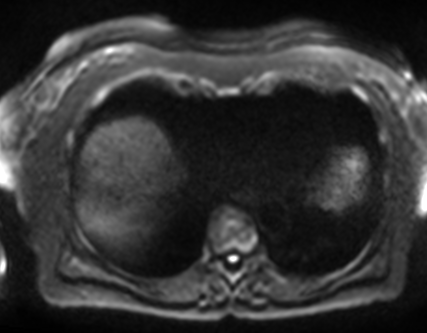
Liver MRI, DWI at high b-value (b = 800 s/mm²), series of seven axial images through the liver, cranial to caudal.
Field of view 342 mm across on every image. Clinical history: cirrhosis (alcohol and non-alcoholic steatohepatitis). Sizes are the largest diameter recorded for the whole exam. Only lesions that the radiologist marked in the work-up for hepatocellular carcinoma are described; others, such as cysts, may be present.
1.
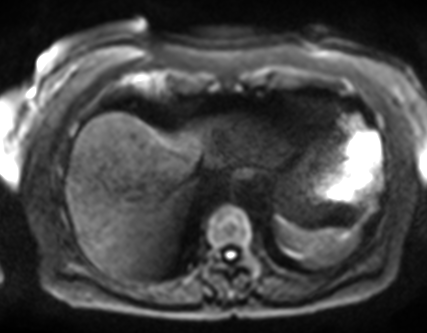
2.
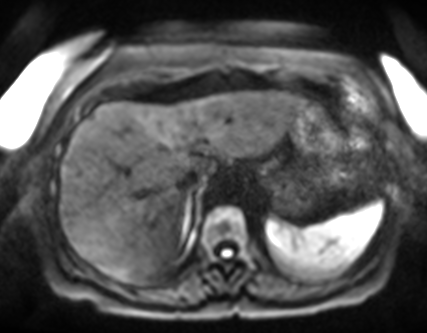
3.
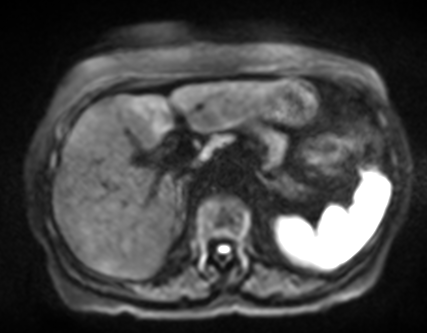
4.
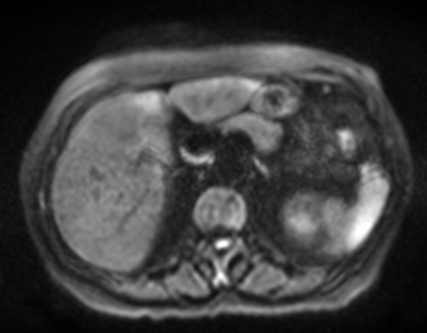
5.
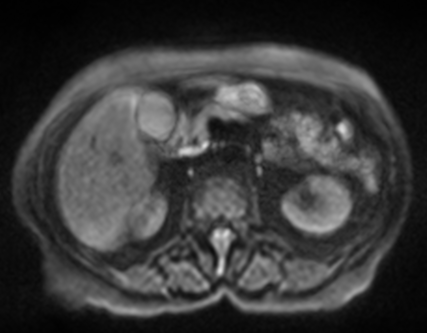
6.
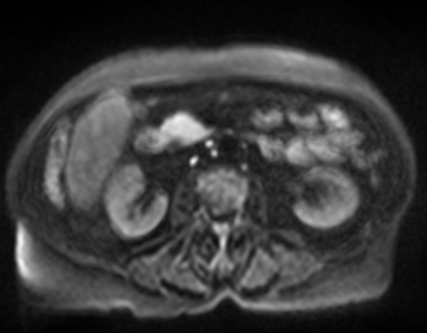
7.
IMPRESSION: No hepatocellular carcinoma was diagnosed in this patient.